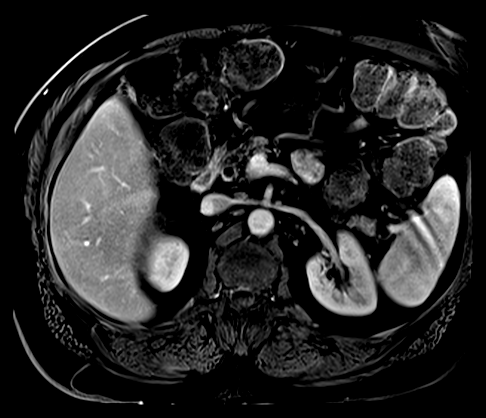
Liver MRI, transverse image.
Fat-suppressed T1, portal venous phase.
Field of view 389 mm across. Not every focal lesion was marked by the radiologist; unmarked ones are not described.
No HCC was found on this exam. Chronic liver disease without cirrhosis.
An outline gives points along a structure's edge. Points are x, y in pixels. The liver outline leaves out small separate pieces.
The liver's border passes through (111, 99) (115, 99) (123, 104) (129, 121) (137, 136) (138, 144) (143, 154) (144, 168) (151, 185) (150, 211) (140, 234) (137, 252) (135, 254) (135, 282) (141, 298) (148, 305) (147, 315) (142, 318) (126, 318) (99, 306) (89, 297) (85, 296) (66, 274) (54, 243) (53, 199) (56, 184) (75, 147) (92, 124) (92, 121) (101, 108).